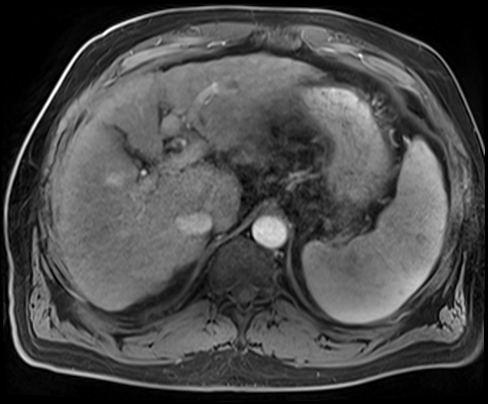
Liver MRI, axial image.
T1 fat-sat after contrast, arterial phase.
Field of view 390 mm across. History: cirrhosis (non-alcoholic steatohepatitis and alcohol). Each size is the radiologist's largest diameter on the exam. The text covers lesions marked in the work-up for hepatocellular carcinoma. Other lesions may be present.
This image shows an 18 mm observation in segment V. It is hyperenhancing in the arterial phase.
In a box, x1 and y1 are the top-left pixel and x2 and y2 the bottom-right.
Position of the observation: x1=108 y1=172 x2=124 y2=184. With all sequences, the radiologist's category is LI-RADS LR-3. Biopsy: well differentiated hepatocellular carcinoma.